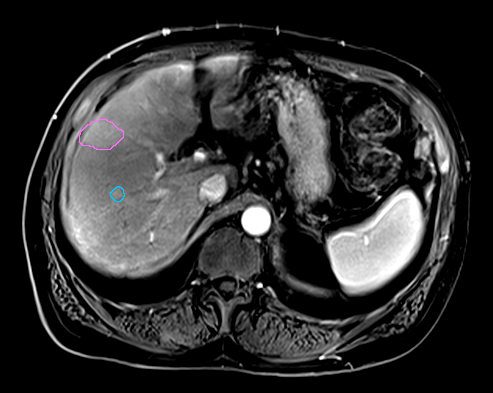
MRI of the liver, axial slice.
Portal venous phase T1 with fat suppression.
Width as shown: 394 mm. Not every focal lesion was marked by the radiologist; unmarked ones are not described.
Reading: This image shows a mass of 35 mm in segment VIII. It is brighter than the liver in the portal venous phase and has no enhancing capsule. Washout in the portal venous phase was recorded for this lesion but is not obvious on this image. 9 mm nodule in segment VIII. It is about isointense to the liver in the portal venous phase and shows no capsule. Washout in the portal venous phase was recorded for this lesion and is subtle at most on this image.
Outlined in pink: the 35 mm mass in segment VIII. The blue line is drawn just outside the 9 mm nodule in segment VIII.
Impression: Whole exam. The 35 mm mass in segment VIII: LR-5, biopsy-proven HCC. The 9 mm nodule in segment VIII: LR-4, presumed dysplastic nodule.